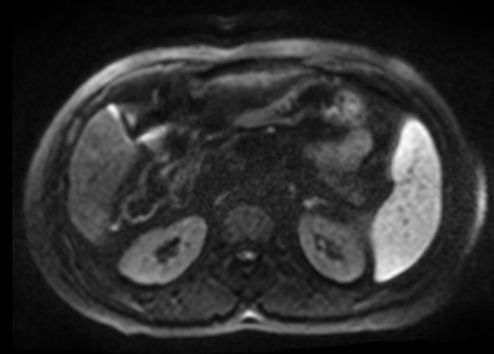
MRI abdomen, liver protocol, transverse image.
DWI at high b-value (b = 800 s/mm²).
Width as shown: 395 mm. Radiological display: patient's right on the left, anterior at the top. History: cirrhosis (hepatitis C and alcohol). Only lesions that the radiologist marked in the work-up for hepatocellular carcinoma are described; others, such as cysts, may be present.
- Findings: This image shows a 12 mm segment 5 lesion. It is brighter than the liver on high b-value diffusion.
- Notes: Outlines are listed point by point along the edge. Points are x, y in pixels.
- Position: The outline of the lesion runs through (110, 103) (113, 103) (118, 110) (118, 116) (115, 119) (111, 117) (107, 110) (107, 107).
- Impression: With all sequences, the radiologist's category is LR-5 (definitely HCC). Diagnosed as hepatocellular carcinoma on imaging.